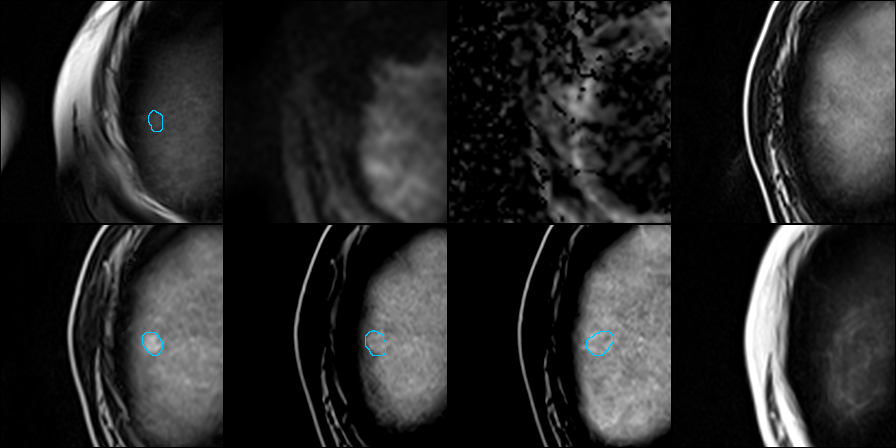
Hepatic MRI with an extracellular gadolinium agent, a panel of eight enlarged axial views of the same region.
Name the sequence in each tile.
Top row, left to right: fat-suppressed T2; high-b DWI; ADC map; pre-contrast T1. Bottom row: arterial phase; portal venous phase; delayed phase; T2 HASTE.
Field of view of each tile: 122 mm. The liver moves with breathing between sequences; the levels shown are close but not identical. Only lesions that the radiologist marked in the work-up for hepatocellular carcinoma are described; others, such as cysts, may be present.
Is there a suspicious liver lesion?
This image shows a 14 mm nodule in segment VII. It is slightly brighter than the liver on T2. It enhances more than the liver in the arterial phase. It is about isointense to the liver in the portal venous phase. It is about isointense to the liver in the delayed phase and is bordered by an enhancing capsule. It is not visible on high b-value diffusion. The radiologist also recorded washout, which is at most subtle on these views.
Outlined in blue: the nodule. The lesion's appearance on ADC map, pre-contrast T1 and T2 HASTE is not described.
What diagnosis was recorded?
14 mm nodule in segment VII. LI-RADS category LR-5 (definitely HCC). Diagnosed as hepatocellular carcinoma on imaging.